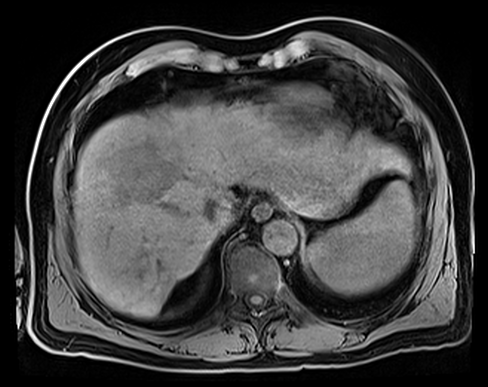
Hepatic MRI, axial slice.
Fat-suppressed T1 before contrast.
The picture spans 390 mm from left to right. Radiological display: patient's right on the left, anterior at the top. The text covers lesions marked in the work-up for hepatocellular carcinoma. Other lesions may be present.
This image shows a 70 mm lesion in segment VIII. It is darker than the liver on pre-contrast T1.
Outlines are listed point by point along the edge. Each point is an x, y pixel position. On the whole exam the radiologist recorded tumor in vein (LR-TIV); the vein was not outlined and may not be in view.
The outline of the lesion runs through 145,144 149,144 165,163 181,172 181,176 171,189 152,202 139,202 123,195 110,170 110,159 115,154.